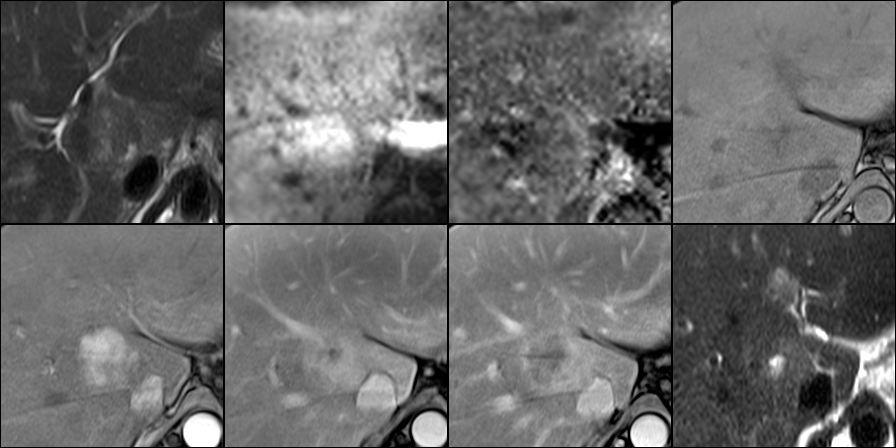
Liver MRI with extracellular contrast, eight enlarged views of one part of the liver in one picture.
Top row, left to right: fat-suppressed T2; high-b DWI; ADC map; pre-contrast T1. Bottom row: arterial phase; portal venous phase; delayed phase; T2 HASTE.
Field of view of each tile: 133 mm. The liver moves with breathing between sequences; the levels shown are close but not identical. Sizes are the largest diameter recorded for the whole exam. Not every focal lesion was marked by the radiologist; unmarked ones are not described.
Findings: There is a 70 mm segment 1 observation. It is mildly hyperintense on T2. It is visible on the ADC map. It is hypointense on pre-contrast T1. It is hyperenhancing in the arterial phase. It is brighter than the liver in the portal venous phase. It has nearly the same signal as the liver in the delayed phase. The radiologist also recorded an enhancing capsule. Washout was recorded for this lesion and is subtle at most on these views. It is cut away from its widest part on these views.
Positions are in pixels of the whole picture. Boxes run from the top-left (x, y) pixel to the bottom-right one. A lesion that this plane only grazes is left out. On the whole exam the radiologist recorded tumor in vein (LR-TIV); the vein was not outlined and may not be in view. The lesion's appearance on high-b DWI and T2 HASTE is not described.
On the fat-suppressed T2 tile, the observation lies within (62, 100) to (176, 170). Position of the observation on the portal venous phase tile: (303, 334) to (368, 390).
Impression: 70 mm observation in segment 1. Further features on the exam: mosaic architecture. Recorded as hepatocellular carcinoma.